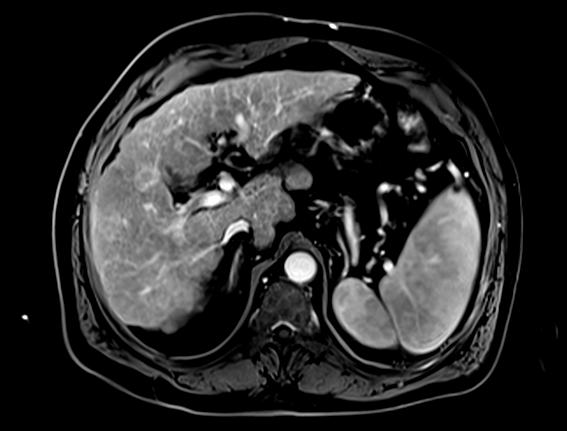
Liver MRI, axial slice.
T1 fat-sat after contrast, portal venous phase.
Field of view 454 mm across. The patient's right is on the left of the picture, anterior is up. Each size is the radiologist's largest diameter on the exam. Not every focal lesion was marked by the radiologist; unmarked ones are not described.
Reading: 48 mm segment 5 lesion. It is brighter than the liver in the portal venous phase and has an enhancing capsule. This slice passes off its center. Washout in the portal venous phase was recorded for this lesion but is not obvious on this image.
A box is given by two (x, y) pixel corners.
Bounding box of the lesion: (135, 166)-(160, 190).
IMPRESSION: With all sequences, the radiologist's category is LI-RADS LR-5. Biopsy showed well differentiated hepatocellular carcinoma.